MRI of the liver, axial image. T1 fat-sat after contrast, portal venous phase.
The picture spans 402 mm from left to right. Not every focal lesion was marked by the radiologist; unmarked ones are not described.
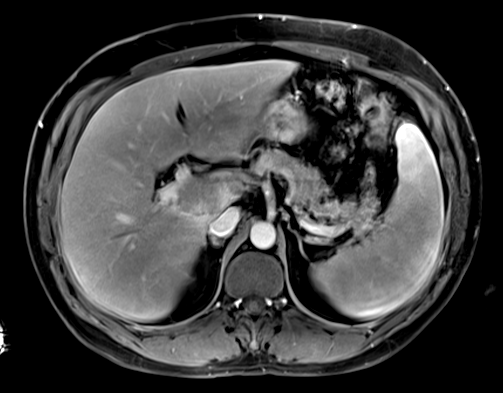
- Findings: Observation of 19 mm in segment VII. It is brighter than the liver in the portal venous phase. An enhancing capsule in the portal venous phase was recorded for this lesion. Washout in the portal venous phase was recorded for this lesion but is not obvious on this image. This image shows an observation of 70 mm in segment I. It shows washout in the portal venous phase. An enhancing capsule in the portal venous phase was recorded for this lesion.
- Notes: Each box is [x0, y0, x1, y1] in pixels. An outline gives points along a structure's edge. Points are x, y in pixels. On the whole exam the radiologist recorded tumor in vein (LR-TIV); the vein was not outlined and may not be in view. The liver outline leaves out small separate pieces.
- Position: Outline of the observation in segment VII: 77,266 84,267 85,282 82,281 77,273. Outline of the observation in segment I: 237,168 239,172 243,173 247,177 247,191 240,194 232,203 220,212 187,213 179,208 181,190 189,179 209,170 228,171.
- Impression: Whole exam. The observation in segment VII: LR-5, biopsy-proven HCC. The observation in segment I: recorded as HCC.
Bounding box of the liver: [62, 62, 294, 320].